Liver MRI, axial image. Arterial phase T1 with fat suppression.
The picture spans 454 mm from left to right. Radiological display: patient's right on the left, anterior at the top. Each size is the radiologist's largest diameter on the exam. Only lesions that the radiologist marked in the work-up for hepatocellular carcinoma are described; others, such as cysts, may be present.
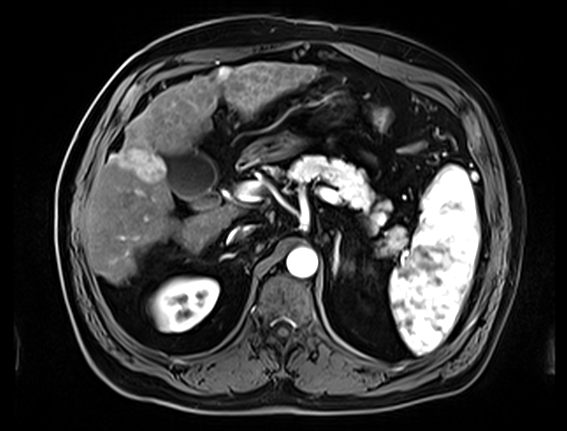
Description: There is a 48 mm observation in segment 5. It enhances more than the liver in the arterial phase.
Summary: With all sequences, the radiologist's category is LR-5 (definitely HCC). Tissue diagnosis: well differentiated HCC.